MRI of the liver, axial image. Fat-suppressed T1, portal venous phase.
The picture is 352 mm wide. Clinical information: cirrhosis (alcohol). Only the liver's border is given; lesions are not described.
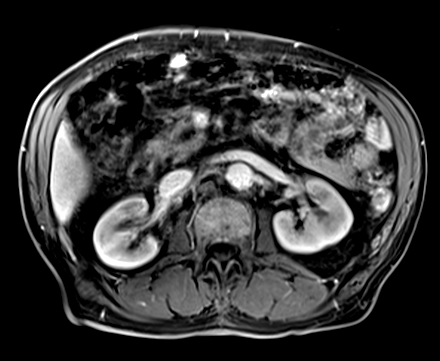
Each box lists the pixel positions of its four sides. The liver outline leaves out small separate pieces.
Bounding box of the liver: left=50, top=91, right=134, bottom=224.